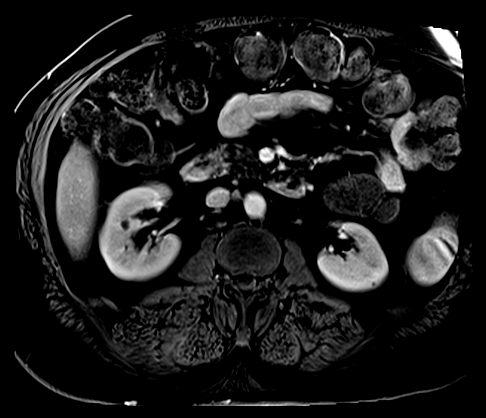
Liver MRI, axial image.
Portal venous phase T1 with fat suppression.
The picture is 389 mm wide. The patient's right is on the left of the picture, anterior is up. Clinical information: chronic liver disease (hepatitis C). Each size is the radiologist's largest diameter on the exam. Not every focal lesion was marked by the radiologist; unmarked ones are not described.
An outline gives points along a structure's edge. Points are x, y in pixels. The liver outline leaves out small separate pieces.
Liver outline: 79,151 88,159 92,166 92,208 88,231 83,241 78,245 74,244 66,236 59,218 59,181 66,159 71,154.